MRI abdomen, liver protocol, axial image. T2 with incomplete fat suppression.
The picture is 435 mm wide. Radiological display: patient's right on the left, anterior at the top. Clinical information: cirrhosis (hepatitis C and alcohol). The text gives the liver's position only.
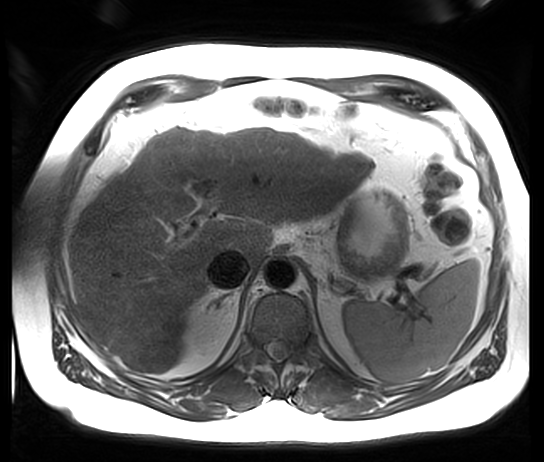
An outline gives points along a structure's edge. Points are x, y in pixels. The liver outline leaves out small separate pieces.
Liver outline: 169,131 284,131 294,138 307,141 313,145 318,145 350,157 360,158 367,165 367,170 362,177 347,184 343,184 325,201 314,206 310,211 281,221 274,221 271,238 265,245 261,254 251,263 249,263 245,256 238,250 217,250 202,265 202,270 212,286 211,293 203,297 199,303 181,319 177,327 177,354 171,360 152,369 138,369 128,364 117,354 109,350 99,340 93,329 88,324 77,302 76,288 72,279 71,236 72,230 78,220 81,219 91,202 104,189 104,187 120,177 145,150 146,145 148,145 151,140 158,135.